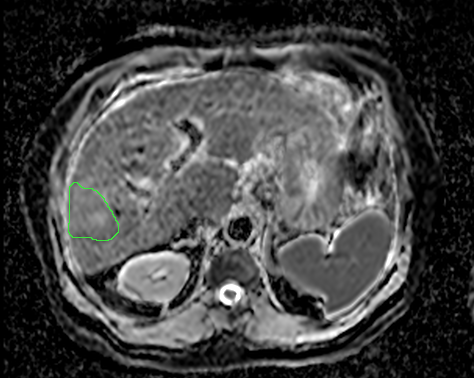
MRI of the liver, axial image.
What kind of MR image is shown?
Apparent diffusion coefficient map.
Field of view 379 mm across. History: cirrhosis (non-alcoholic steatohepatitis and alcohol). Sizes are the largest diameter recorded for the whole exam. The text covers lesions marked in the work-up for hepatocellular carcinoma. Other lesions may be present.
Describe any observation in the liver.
There is an observation of 6.3 cm in segments 5, 6, 7 and 8. It is visible on the ADC map.
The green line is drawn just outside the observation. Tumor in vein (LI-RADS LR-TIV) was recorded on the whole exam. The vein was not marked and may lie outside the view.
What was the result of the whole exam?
Biopsy showed hepatocellular carcinoma.